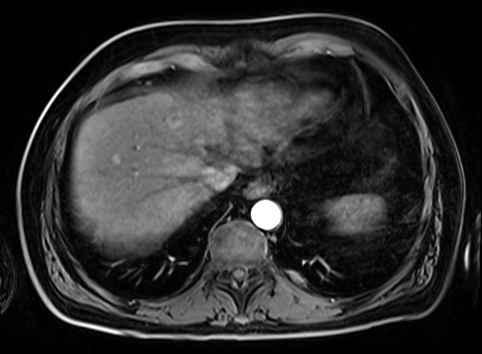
MRI of the liver, transverse image.
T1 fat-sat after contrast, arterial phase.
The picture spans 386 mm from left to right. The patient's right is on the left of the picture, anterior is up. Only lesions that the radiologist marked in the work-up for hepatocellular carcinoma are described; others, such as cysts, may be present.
{"findings": "There is a 9 mm segment 8 observation. It shows arterial phase hyperenhancement. A 1.2 cm segment 4 observation is seen. It is hyperenhancing in the arterial phase.", "impression": "Whole exam. The observation in segment 8: LR-3, presumed dysplastic nodule. The observation in segment 4: LR-5, HCC by imaging."}